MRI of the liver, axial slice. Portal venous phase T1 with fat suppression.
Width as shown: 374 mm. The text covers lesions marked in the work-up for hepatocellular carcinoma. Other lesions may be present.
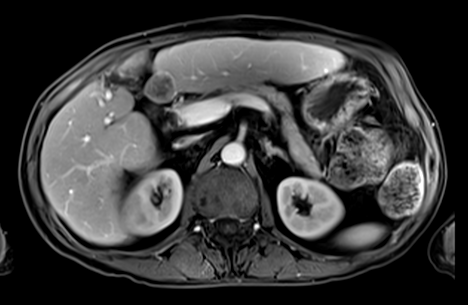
There is a lesion of 26 mm in segment 3. It is darker than the liver in the portal venous phase (washout). An enhancing capsule in the portal venous phase was recorded for this lesion.
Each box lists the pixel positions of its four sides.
The lesion lies within left=146, top=74, right=177, bottom=103.